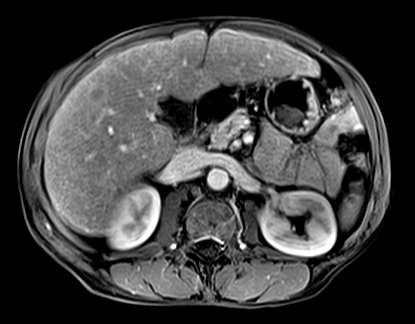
MRI of the liver, axial image.
Delayed phase T1 with fat suppression.
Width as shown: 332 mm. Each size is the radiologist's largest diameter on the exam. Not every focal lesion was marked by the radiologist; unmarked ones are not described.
22 mm segment V nodule. It shows subtle washout in the delayed phase and is bordered by an enhancing capsule.
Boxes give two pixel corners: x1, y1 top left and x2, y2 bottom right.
The nodule lies within x1=86 y1=84 x2=107 y2=105. Reading of the full exam: LI-RADS category LR-5 (definitely HCC). Biopsy: poorly differentiated hepatocellular carcinoma.